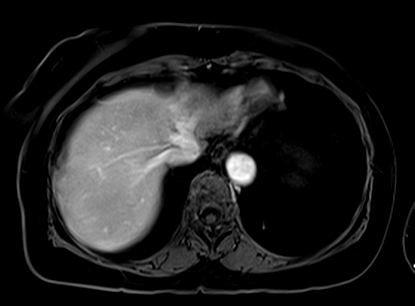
MRI abdomen, liver protocol, transverse image.
Fat-suppressed T1, portal venous phase.
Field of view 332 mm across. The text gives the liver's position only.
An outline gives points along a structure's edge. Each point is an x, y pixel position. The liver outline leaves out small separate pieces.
Liver outline: 156,82 170,82 189,88 209,100 214,105 207,125 207,139 201,160 199,163 193,164 177,163 175,165 168,166 164,170 162,185 160,188 158,215 149,229 135,243 123,248 91,248 86,245 74,231 67,221 59,204 59,145 66,134 89,112 93,111 111,96 131,88.